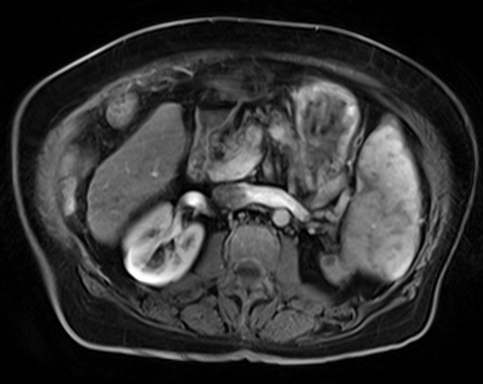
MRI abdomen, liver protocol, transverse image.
T1 fat-sat after contrast, arterial phase.
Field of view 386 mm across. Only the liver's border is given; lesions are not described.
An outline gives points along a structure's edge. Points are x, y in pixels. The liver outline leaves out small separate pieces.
The outline of the liver runs through 167,105 173,105 177,108 181,131 181,148 173,165 172,174 163,187 145,198 135,207 114,238 104,238 97,232 89,220 89,195 95,175 103,164 129,144 155,114 163,106.